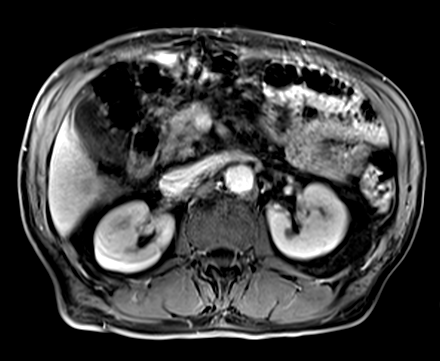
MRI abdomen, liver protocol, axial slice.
T1 fat-sat after contrast, delayed phase.
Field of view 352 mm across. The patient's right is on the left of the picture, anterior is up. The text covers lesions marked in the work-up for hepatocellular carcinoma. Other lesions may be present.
An observation of 3.0 cm in segment 5 is seen. It shows washout in the delayed phase. It is cut away from its widest part here.
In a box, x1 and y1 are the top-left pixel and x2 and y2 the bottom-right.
Position of the observation: x1=80 y1=175 x2=97 y2=193. With all sequences, the radiologist's category is LR-5, definitely HCC. HCC by imaging criteria.